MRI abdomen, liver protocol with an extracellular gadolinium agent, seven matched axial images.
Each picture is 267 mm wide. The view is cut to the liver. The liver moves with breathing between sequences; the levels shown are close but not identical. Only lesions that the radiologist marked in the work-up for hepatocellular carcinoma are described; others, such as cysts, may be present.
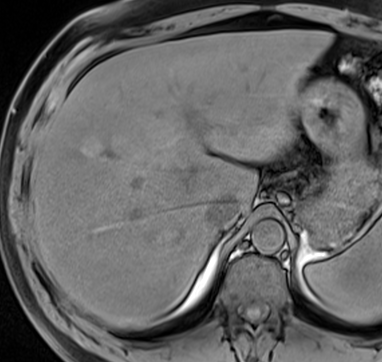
1. Unenhanced T1 fat-sat. A 7.0 cm segment I lesion has low signal on pre-contrast T1.
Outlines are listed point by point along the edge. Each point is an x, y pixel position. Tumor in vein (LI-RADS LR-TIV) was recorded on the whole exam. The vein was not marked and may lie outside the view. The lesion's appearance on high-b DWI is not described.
Outline of the lesion in segment I: (188, 154) (201, 154) (218, 163) (227, 175) (225, 188) (219, 193) (209, 195) (178, 194) (167, 191) (162, 185) (163, 168) (166, 161) (175, 155).
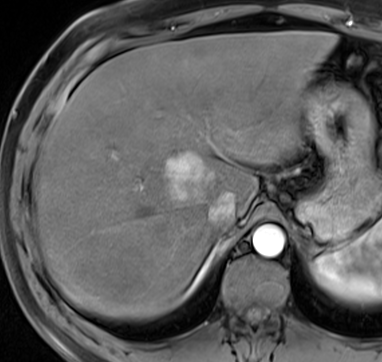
2. Fat-suppressed T1, arterial phase. The lesion in segment I enhances more than the liver in the arterial phase. The outline of the lesion in segment I runs through (178, 152) (195, 152) (213, 174) (214, 181) (208, 188) (206, 202) (201, 202) (193, 208) (178, 208) (172, 206) (168, 196) (167, 166) (170, 159).
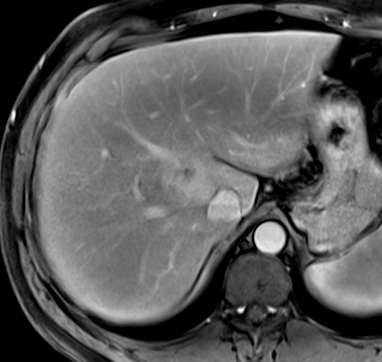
3. Portal venous phase T1 with fat suppression. The lesion in segment I is brighter than the liver in the portal venous phase. Outline of the lesion in segment I: (181, 156) (198, 156) (210, 163) (217, 182) (210, 197) (205, 202) (178, 202) (172, 199) (166, 192) (162, 180) (163, 166) (170, 160).
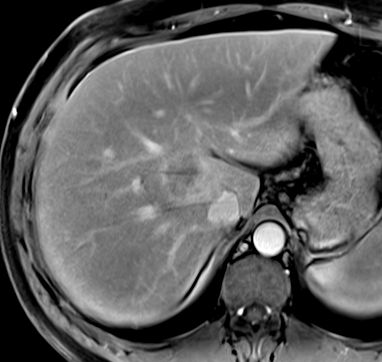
4. Fat-suppressed T1, delayed phase. The lesion in segment I has nearly the same signal as the liver in the delayed phase. The outline of the lesion in segment I runs through (184, 152) (207, 152) (218, 158) (225, 165) (229, 175) (222, 182) (211, 201) (183, 201) (164, 191) (164, 164) (172, 155).
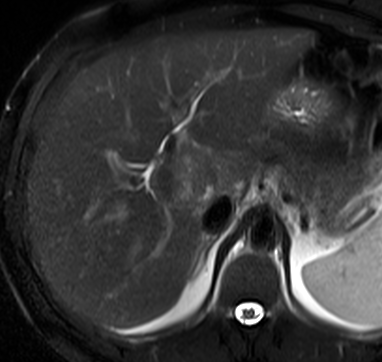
5. Fat-suppressed T2. The lesion in segment I is slightly brighter than the liver on T2. The outline of the lesion in segment I runs through (177, 148) (193, 148) (231, 158) (242, 167) (246, 179) (238, 181) (233, 192) (218, 194) (208, 204) (199, 207) (165, 205) (153, 192) (150, 182) (168, 155).
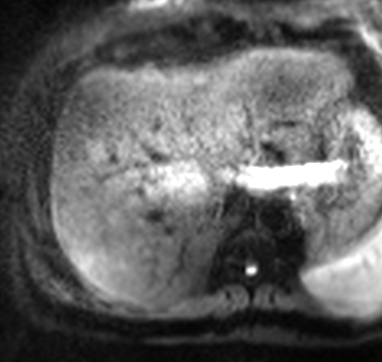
6. Diffusion-weighted, high b-value (b = 600 s/mm²).
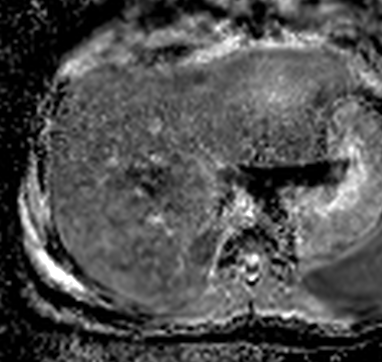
7. ADC map. The lesion in segment I can be seen on the ADC map. Outline of the lesion in segment I: (188, 164) (221, 164) (232, 168) (234, 172) (218, 202) (185, 205) (177, 200) (174, 178).
The radiologist also recorded an enhancing capsule. Washout was recorded for this lesion and is subtle at most on these images. It is cut away from its widest part on these views. Further features on the exam: mosaic architecture. Recorded as hepatocellular carcinoma. Another marked finding is a 2.2 cm lesion in segment VIII (LR-3, biopsy-proven dysplastic nodule).